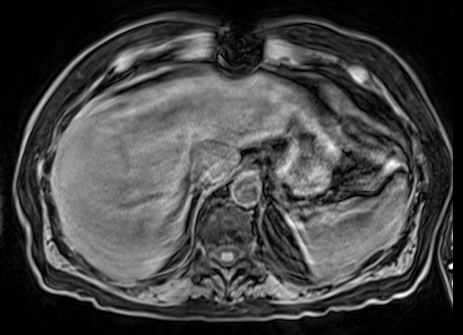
MRI abdomen, liver protocol, axial image.
Pre-contrast T1 with fat suppression.
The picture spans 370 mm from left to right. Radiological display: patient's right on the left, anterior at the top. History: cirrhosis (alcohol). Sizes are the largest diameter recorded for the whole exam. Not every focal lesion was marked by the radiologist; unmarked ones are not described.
Description: This image shows an observation in segments II and IV. It is slightly brighter than the liver on pre-contrast T1.
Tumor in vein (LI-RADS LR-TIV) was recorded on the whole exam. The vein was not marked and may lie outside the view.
Impression: Tissue diagnosis: well differentiated HCC.